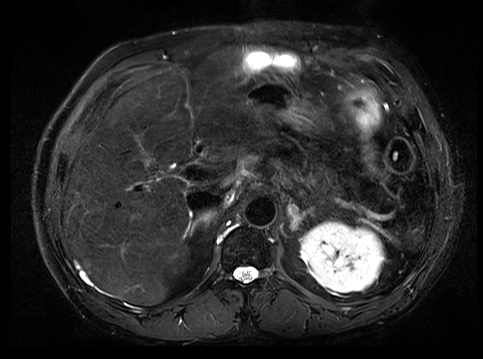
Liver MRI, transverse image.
Fat-suppressed T2.
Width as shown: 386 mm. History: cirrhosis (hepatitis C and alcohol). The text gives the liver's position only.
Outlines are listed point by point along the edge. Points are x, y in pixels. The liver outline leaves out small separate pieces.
The liver's border passes through 224,51 230,52 230,72 233,91 240,116 244,124 245,132 242,139 229,146 213,142 199,134 179,157 169,161 163,167 155,170 146,177 148,185 161,182 173,182 187,187 184,194 187,225 182,237 187,249 187,258 185,265 176,275 164,296 144,303 128,300 119,294 100,286 90,277 67,237 65,228 65,201 72,170 110,110 122,95 138,87 151,84 176,69 188,70 195,75 206,61 211,58 216,58.